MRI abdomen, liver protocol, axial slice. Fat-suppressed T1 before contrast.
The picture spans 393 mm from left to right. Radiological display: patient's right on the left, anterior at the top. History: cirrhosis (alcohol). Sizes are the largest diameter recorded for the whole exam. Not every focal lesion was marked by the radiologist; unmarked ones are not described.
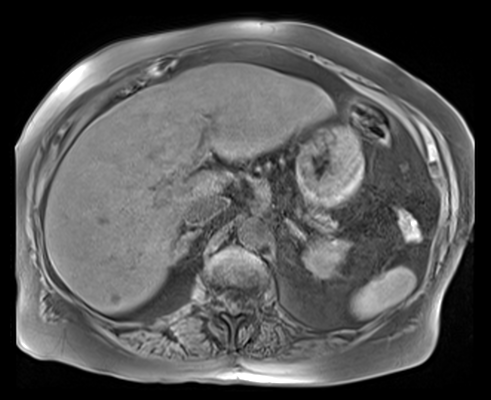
This image shows a nodule of 16 mm in segment VII. It is visible on pre-contrast T1. This slice passes off its center.
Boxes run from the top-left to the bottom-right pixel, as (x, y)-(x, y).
Position of the nodule: (110, 294)-(121, 304). With all sequences, the radiologist's category is LR-5, definitely HCC. Diagnosed as hepatocellular carcinoma on imaging.